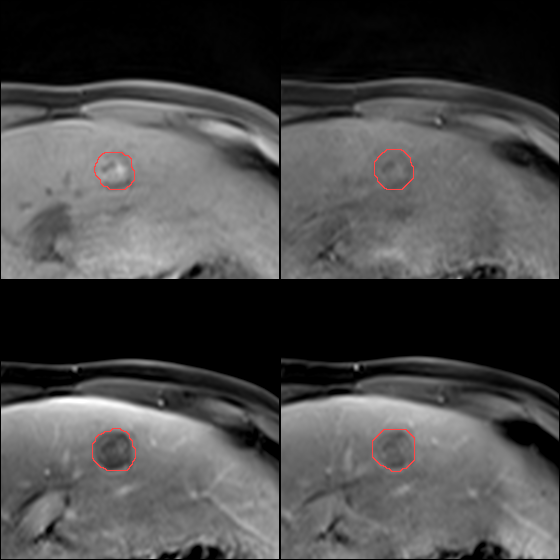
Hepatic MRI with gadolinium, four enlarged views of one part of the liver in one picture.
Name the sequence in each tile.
Top row, left to right: pre-contrast T1; arterial phase. Bottom row: portal venous phase; delayed phase.
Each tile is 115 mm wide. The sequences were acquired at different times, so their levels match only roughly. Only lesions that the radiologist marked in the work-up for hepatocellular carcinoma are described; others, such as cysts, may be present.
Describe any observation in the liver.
There is an 18 mm lesion in segment 2. It is mildly hyperintense on pre-contrast T1. It is about isointense to the liver in the arterial phase. It shows washout in the portal venous phase. It is darker than the liver in the delayed phase (washout). An enhancing capsule was recorded for this lesion. Arterial phase hyperenhancement was recorded for this lesion but is not obvious on these views.
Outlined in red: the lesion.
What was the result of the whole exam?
18 mm segment 2 lesion. Also recorded: blood products in the lesion and necrosis. LI-RADS category LR-5 (definitely HCC). HCC by imaging criteria.